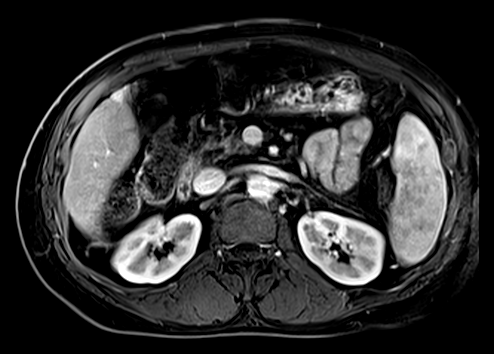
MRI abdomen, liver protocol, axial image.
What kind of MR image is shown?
T1 fat-sat after contrast, portal venous phase.
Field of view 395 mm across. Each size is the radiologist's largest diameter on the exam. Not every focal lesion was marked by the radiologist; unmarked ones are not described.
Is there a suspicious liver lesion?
This image shows a nodule of 12 mm in segment 5. It is brighter than the liver in the portal venous phase and has no enhancing capsule. Washout in the portal venous phase was recorded for this lesion but is not obvious on this image.
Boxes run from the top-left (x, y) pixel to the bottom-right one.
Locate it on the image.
Bounding box of the nodule: (111, 90) to (124, 104).